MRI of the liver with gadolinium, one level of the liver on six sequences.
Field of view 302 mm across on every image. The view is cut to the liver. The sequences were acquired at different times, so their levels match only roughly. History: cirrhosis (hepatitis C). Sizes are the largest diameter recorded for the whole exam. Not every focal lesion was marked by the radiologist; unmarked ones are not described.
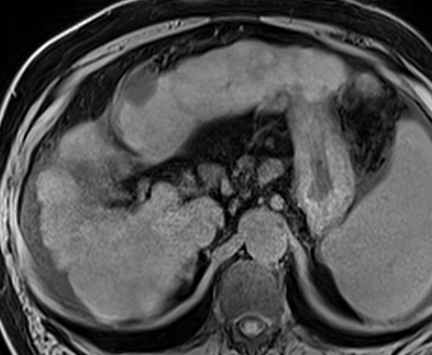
1. Unenhanced T1 fat-sat.
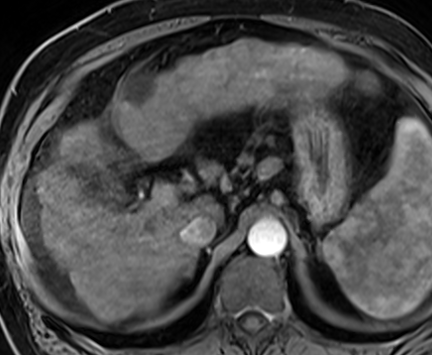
2. Arterial phase, first of three in one breath-hold.
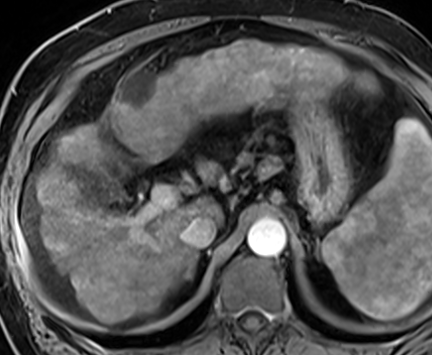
3. Second of three arterial acquisitions.
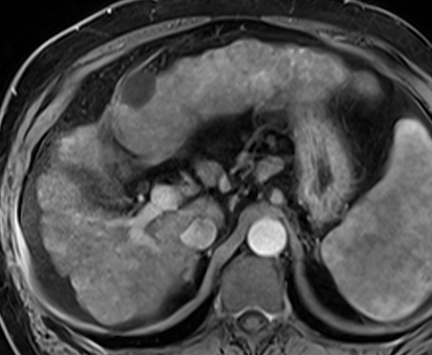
4. Arterial phase, third of three in one breath-hold.
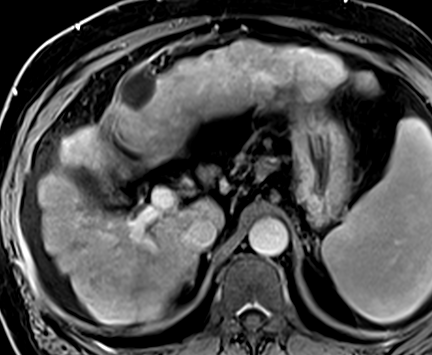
5. T1 fat-sat after contrast, portal venous phase.
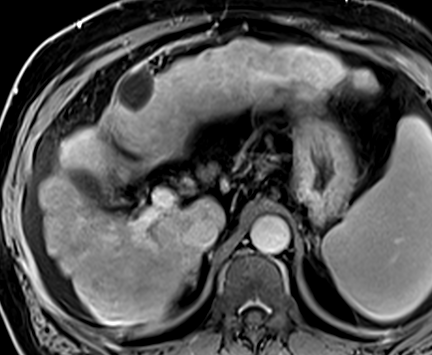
6. Fat-suppressed T1, delayed phase.
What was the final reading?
No HCC was found on this exam.